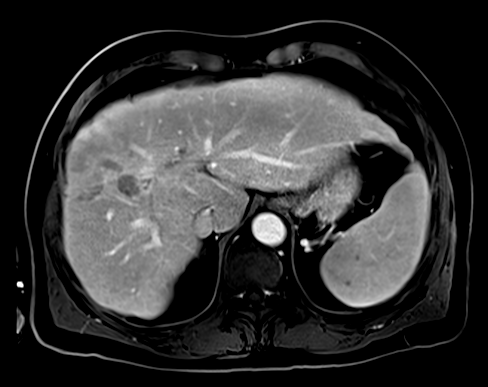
Hepatic MRI, axial slice.
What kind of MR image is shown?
Delayed phase T1 with fat suppression.
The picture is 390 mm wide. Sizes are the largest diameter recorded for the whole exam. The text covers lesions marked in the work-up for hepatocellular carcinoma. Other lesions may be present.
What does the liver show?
A 7.0 cm segment 8 lesion is seen. It shows washout in the delayed phase and has an enhancing capsule. It is cut away from its widest part here.
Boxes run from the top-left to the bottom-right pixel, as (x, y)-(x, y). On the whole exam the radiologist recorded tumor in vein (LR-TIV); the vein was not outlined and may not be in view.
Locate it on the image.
The lesion lies within (101, 148)-(153, 201).